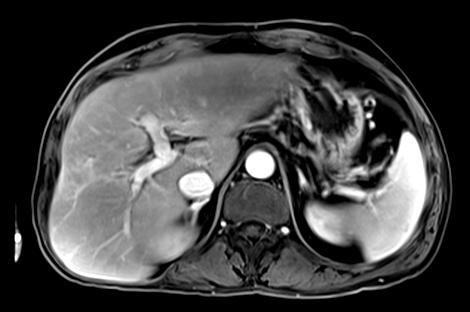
MRI of the liver, transverse image.
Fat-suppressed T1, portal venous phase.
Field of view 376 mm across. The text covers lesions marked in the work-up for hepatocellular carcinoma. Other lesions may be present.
{"impression": "No hepatocellular carcinoma was diagnosed in this patient. Known cirrhosis."}